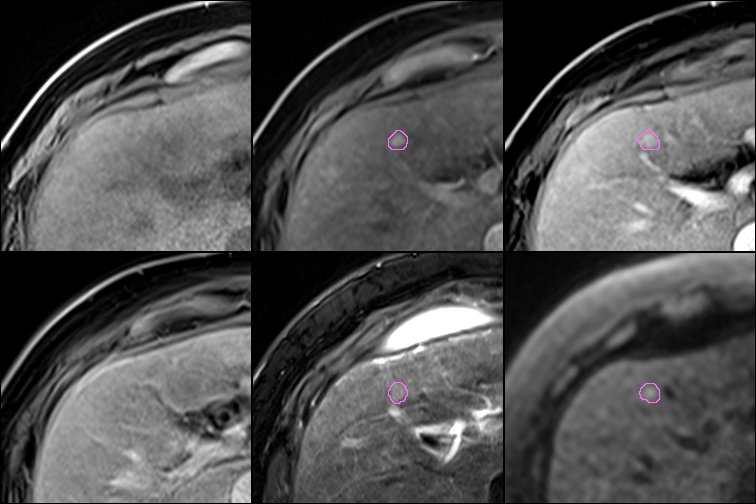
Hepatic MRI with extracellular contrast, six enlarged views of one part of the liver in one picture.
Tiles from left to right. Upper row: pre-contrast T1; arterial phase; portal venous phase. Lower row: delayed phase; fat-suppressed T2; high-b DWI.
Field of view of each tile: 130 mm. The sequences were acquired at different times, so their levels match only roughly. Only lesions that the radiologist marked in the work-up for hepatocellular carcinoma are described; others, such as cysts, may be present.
Reading: There is a nodule of 9 mm in segment VIII. It is hyperenhancing in the arterial phase. It stays brighter than the liver in the portal venous phase (no washout) and shows no capsule. It is slightly brighter than the liver on T2. It has high signal on high b-value diffusion. It has no correlate on pre-contrast T1 or in the delayed phase.
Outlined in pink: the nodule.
IMPRESSION: 9 mm nodule in segment VIII. Major LI-RADS features recorded: arterial phase hyperenhancement. LR-4 (probably HCC). The major features alone give LR-3; ancillary features allow a step up to LR-4. Recorded as a presumed dysplastic nodule; not diagnosed as HCC.